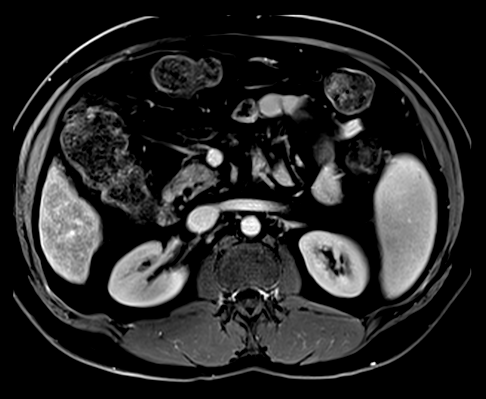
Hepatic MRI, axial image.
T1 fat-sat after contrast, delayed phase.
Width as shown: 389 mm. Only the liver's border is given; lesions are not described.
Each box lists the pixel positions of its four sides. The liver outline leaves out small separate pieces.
Bounding box of the liver: left=37, top=163, right=100, bottom=279.